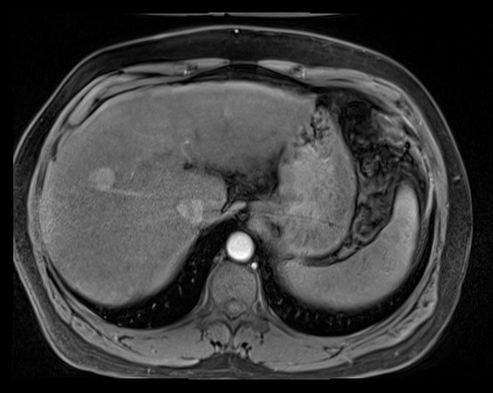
MRI of the liver, axial image.
Fat-suppressed T1, arterial phase.
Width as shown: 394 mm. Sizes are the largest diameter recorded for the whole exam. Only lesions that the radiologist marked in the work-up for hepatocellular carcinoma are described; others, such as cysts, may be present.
FINDINGS: Lesion in segment 8. It is hyperenhancing in the arterial phase.
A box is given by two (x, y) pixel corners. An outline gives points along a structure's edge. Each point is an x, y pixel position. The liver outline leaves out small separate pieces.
Bounding box of the lesion: (83, 167)-(114, 192).
Impression: On the whole exam it was read as LI-RADS LR-5. HCC by imaging criteria.
Liver outline: (220, 85) (266, 85) (280, 89) (289, 89) (307, 101) (309, 108) (308, 123) (302, 133) (292, 144) (266, 163) (253, 176) (252, 180) (240, 193) (221, 209) (220, 213) (215, 218) (191, 234) (190, 238) (174, 259) (165, 279) (156, 288) (126, 302) (97, 303) (86, 296) (75, 284) (61, 273) (52, 252) (50, 242) (46, 234) (43, 212) (40, 204) (43, 182) (50, 165) (59, 150) (69, 140) (76, 128) (87, 118) (112, 103) (128, 96) (146, 93) (153, 90) (183, 86).